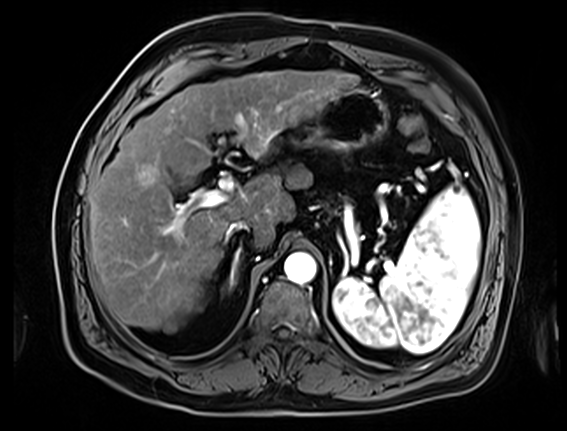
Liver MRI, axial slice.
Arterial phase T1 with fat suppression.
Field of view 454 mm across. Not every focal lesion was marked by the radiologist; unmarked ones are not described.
- Findings: There is a 48 mm lesion in segment 5. It shows arterial phase hyperenhancement. This slice passes off its center.
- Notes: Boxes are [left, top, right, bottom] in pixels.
- Position: Position of the lesion: [137, 163, 159, 185].
- Impression: On the whole exam it was read as LI-RADS category LR-5 (definitely HCC). Tissue diagnosis: well differentiated HCC.